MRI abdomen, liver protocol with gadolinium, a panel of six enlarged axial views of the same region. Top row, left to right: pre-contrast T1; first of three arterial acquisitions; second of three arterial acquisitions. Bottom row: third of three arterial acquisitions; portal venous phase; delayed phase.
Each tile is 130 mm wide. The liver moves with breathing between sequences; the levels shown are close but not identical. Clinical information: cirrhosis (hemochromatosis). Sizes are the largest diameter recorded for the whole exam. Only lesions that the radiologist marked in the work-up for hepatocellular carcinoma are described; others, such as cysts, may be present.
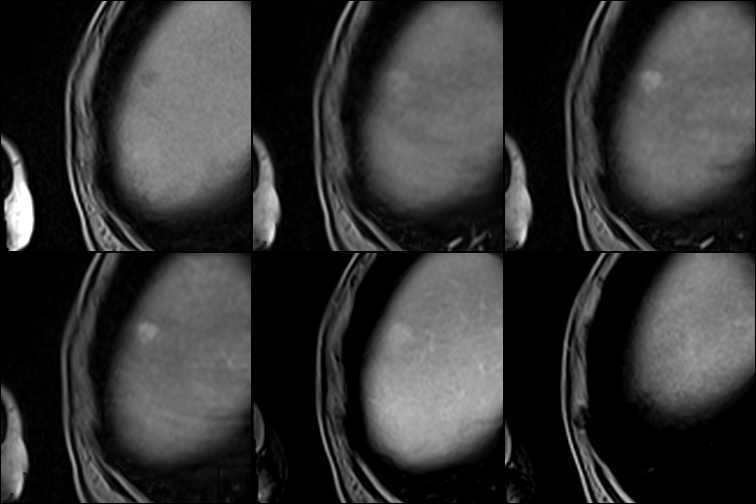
There is a 12 mm segment 7 lesion. It has low signal on pre-contrast T1. It shows arterial phase hyperenhancement. It shows no washout in the portal venous phase and has no enhancing capsule. It is not visible in the delayed phase.
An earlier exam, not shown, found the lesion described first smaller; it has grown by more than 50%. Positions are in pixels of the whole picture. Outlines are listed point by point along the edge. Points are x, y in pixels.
Outline of the lesion on the pre-contrast T1 tile: (146, 70) (152, 70) (158, 75) (158, 80) (150, 88) (144, 88) (141, 83) (141, 73). LR-4 (probably HCC). The major features alone would give LR-5; the radiologist chose one step lower. The radiologist's working diagnosis was a dysplastic nodule.